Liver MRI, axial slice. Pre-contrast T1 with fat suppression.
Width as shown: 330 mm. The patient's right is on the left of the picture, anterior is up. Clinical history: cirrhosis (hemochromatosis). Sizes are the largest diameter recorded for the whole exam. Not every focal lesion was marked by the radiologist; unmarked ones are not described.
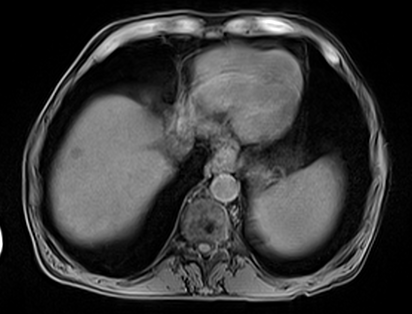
Findings: This image shows a lesion of 1.2 cm in segment 7. It is hypointense on pre-contrast T1.